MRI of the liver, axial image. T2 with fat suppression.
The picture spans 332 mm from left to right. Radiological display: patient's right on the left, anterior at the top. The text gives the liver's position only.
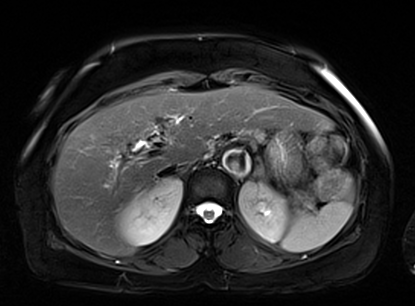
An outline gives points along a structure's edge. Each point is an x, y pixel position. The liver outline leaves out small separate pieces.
Liver outline: (245, 88) (271, 92) (283, 100) (319, 114) (331, 120) (334, 123) (334, 129) (286, 129) (265, 128) (263, 126) (255, 126) (253, 128) (245, 129) (229, 129) (221, 132) (207, 143) (206, 152) (202, 157) (196, 160) (184, 161) (177, 164) (170, 161) (163, 164) (153, 174) (152, 181) (123, 201) (111, 215) (111, 220) (117, 232) (132, 246) (138, 248) (131, 254) (108, 253) (85, 242) (61, 218) (54, 203) (53, 182) (59, 156) (68, 137) (74, 129) (96, 115) (107, 112) (136, 98) (167, 97) (169, 95) (185, 94) (211, 94) (213, 92) (234, 91) (236, 89).